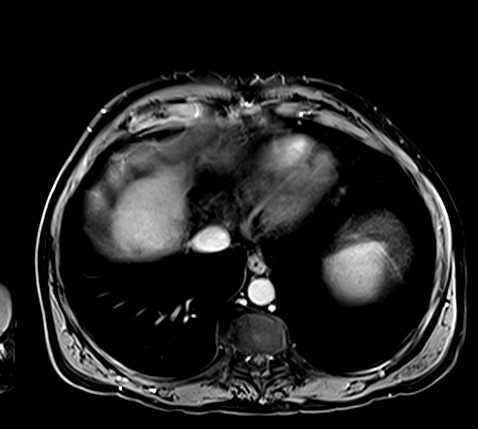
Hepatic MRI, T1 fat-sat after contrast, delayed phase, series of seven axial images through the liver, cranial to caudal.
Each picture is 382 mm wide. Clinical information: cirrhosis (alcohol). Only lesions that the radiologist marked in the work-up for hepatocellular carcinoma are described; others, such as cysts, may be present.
1.
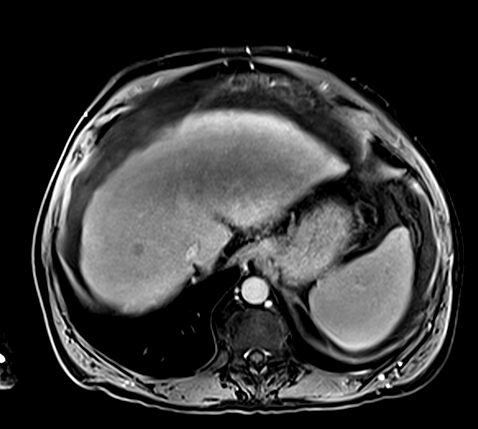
2. A 15 mm segment 7 nodule washes out in the delayed phase.
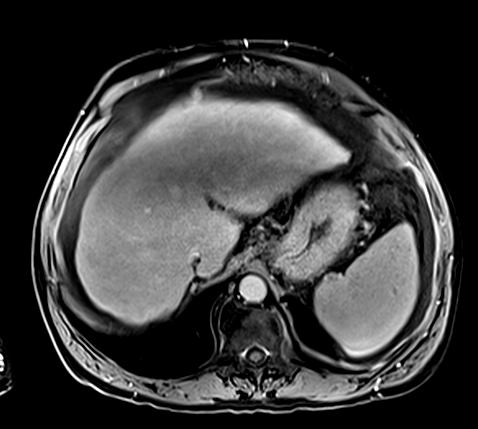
3.
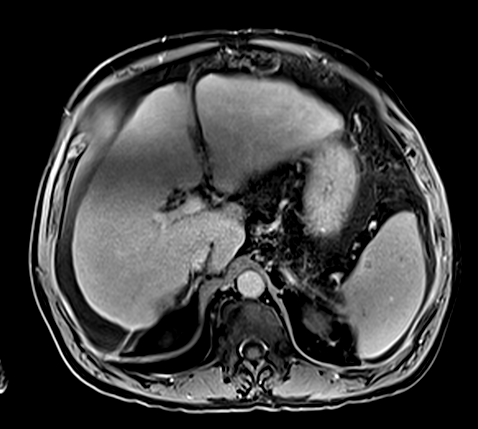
4.
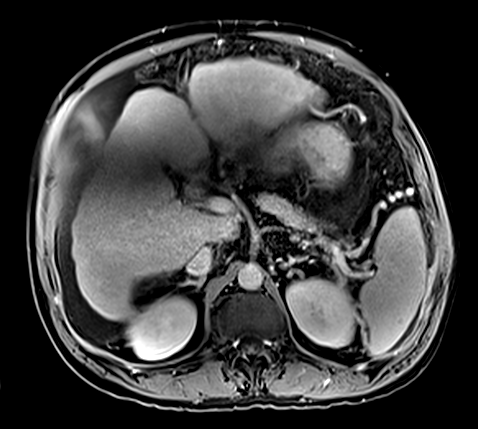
5.
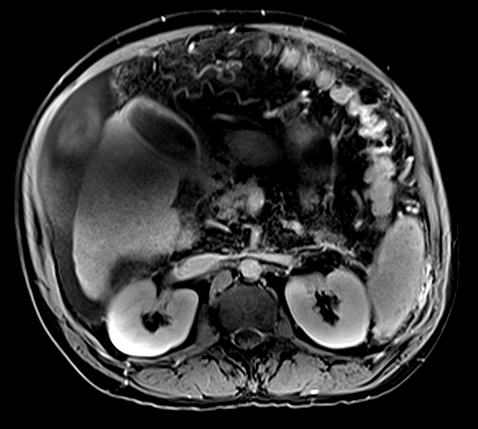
6.
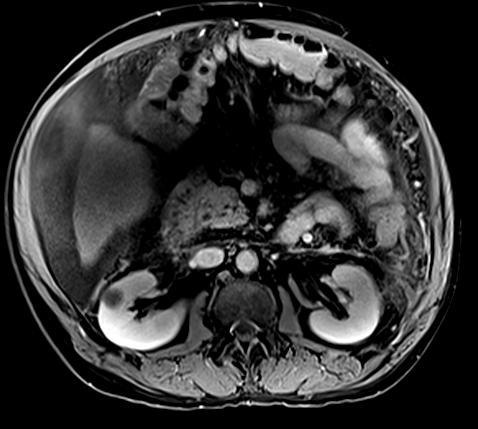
7.
One lesion marked on this exam: 15 mm segment 7 nodule, LR-5, biopsy-proven HCC. Recorded pattern: single tumor; Barcelona criteria: very early stage. The radiologist recorded moderate cirrhotic distortion.